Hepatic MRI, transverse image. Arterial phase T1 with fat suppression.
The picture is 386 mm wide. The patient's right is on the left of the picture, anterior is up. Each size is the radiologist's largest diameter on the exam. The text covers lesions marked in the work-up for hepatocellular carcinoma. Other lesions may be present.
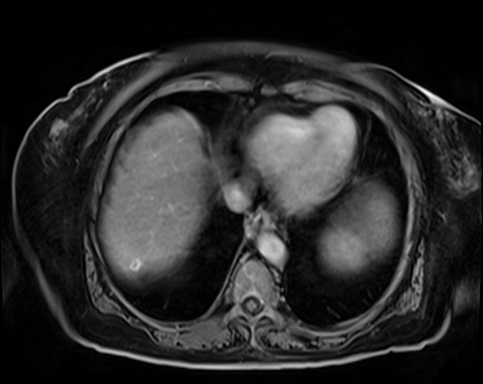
Description: This image shows an observation of 12 mm in segment 7. It shows arterial phase hyperenhancement.
Impression: On the whole exam it was read as LR-4, probably HCC. The radiologist's working diagnosis was a dysplastic nodule.